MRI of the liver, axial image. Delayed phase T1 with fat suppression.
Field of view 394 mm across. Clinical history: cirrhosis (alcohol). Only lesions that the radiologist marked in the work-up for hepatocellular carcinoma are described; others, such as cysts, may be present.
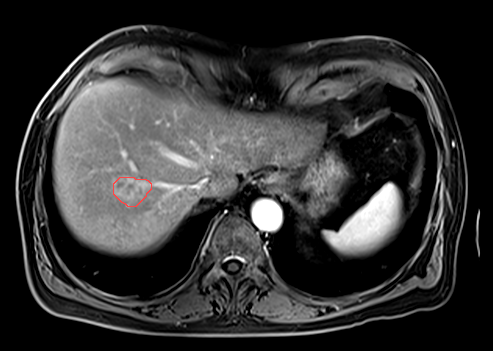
There is a 30 mm observation in segment VII. It is about isointense to the liver in the delayed phase. An enhancing capsule in the delayed phase was recorded for this lesion. Washout in the delayed phase was recorded for this lesion and is subtle at most on this image.
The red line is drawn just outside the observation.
On the whole exam it was read as LR-5 (definitely HCC). Biopsy showed poorly differentiated hepatocellular carcinoma.